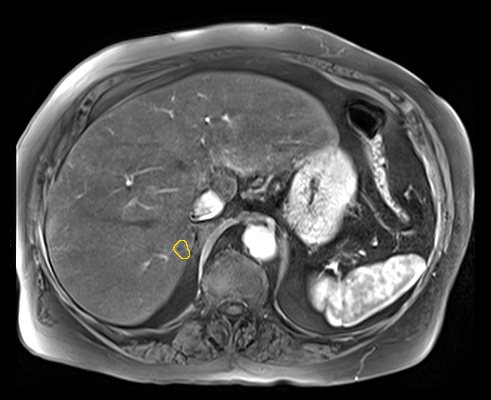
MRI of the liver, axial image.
Fat-suppressed T1, arterial phase.
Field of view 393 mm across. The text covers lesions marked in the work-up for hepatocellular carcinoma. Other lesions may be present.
Observation of 12 mm in segment 6. It is about isointense to the liver in the arterial phase. Arterial phase hyperenhancement was recorded for this lesion but is not obvious on this image.
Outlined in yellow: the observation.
Reading of the full exam: LI-RADS LR-5. Diagnosed as hepatocellular carcinoma on imaging.